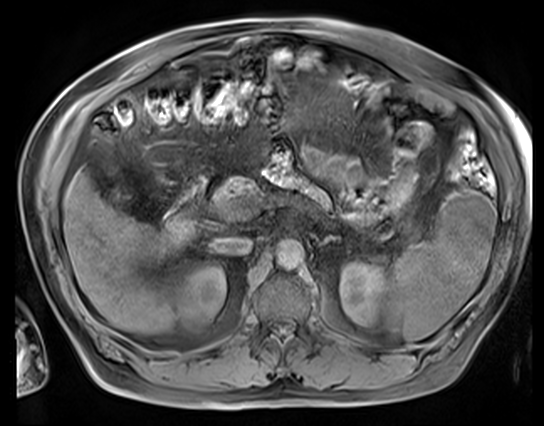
Hepatic MRI, axial slice.
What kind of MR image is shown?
Unenhanced T1 fat-sat.
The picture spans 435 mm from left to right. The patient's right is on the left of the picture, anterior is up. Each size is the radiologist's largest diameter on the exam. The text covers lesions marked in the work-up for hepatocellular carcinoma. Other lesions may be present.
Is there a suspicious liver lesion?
No HCC was found on this exam. Background: cirrhosis.